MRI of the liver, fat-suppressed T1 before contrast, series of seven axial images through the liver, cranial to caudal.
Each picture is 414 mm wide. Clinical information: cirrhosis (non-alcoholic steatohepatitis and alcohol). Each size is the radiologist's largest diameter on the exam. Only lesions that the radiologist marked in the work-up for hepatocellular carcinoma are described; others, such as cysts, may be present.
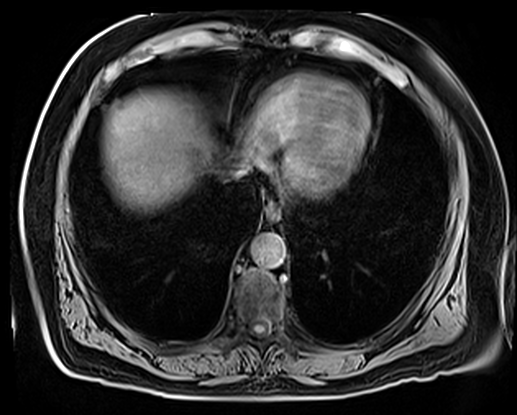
Image 1 of 7
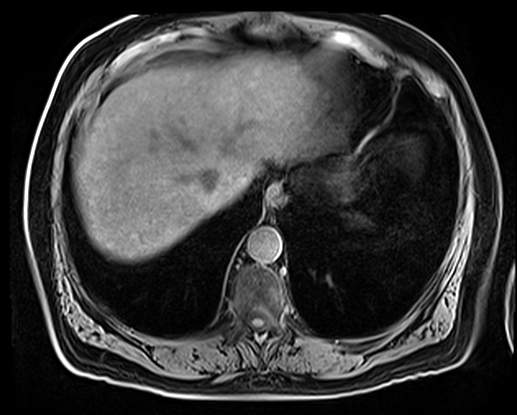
Image 2 of 7
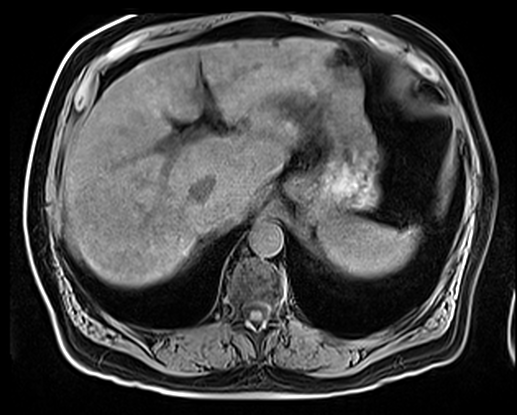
Image 3 of 7
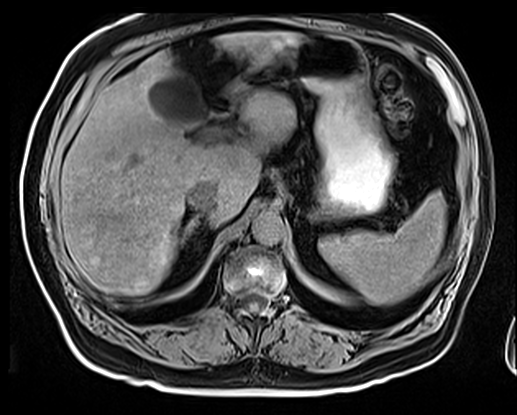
Image 4 of 7: A 1.2 cm nodule in segment III is brighter than the liver on pre-contrast T1.
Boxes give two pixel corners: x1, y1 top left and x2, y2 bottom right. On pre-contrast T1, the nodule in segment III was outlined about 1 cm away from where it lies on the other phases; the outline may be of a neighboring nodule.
The nodule in segment III lies within x1=272 y1=39 x2=281 y2=48.
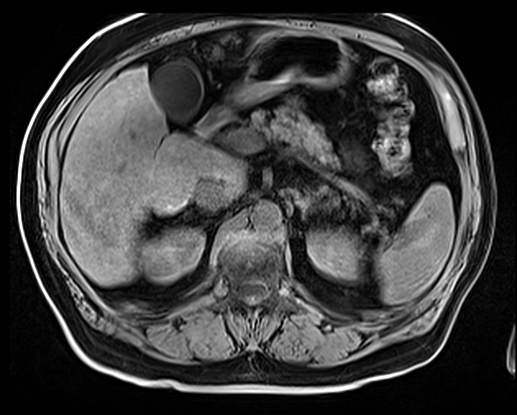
Image 5 of 7
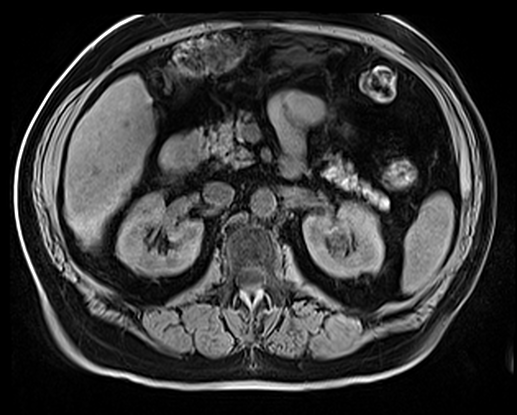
Image 6 of 7
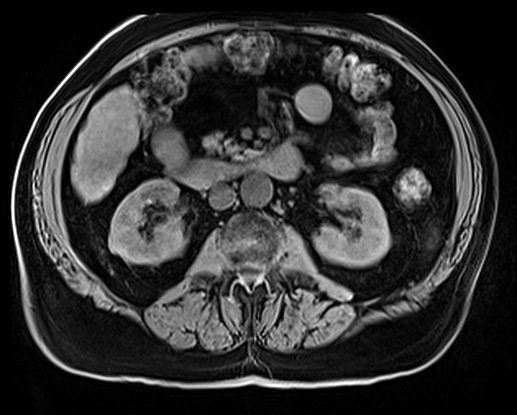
Image 7 of 7
Description: The 2.8 cm nodule in segment VII has no correlate on pre-contrast T1. The nodule of 1.2 cm in segment VI cannot be told from the liver on pre-contrast T1. The 1.9 cm nodule in segment VIII has no correlate on pre-contrast T1. The nodule of 1.2 cm in segment VII cannot be told from the liver on pre-contrast T1.
Summary: Marked on the whole exam (five): nodule of 1.2 cm in segment VII, LR-3, presumed dysplastic nodule; nodule of 1.2 cm in segment VI, LR-5, HCC by imaging; 1.9 cm nodule in segment VIII, LR-4, presumed dysplastic nodule; 2.8 cm nodule in segment VII, LR-5, biopsy-proven HCC; 1.2 cm nodule in segment III, LR-5, HCC by imaging. Multiple tumors, beyond early stage by the Barcelona criteria. The radiologist recorded extensive cirrhotic distortion and varices as a sign of portal hypertension.